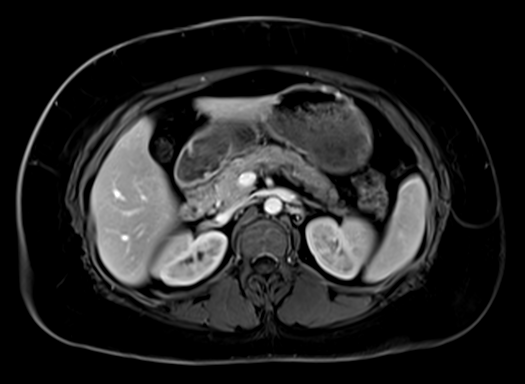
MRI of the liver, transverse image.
Portal venous phase T1 with fat suppression.
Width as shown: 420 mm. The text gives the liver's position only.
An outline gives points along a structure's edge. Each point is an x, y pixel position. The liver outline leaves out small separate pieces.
The liver's border passes through 139,117 153,118 153,124 150,128 148,151 165,179 166,185 176,202 179,212 170,228 155,246 152,268 150,271 150,281 143,285 133,285 114,278 103,261 100,248 97,243 97,238 92,229 92,182 94,179 95,169 100,165 100,161 112,146 118,142 125,128. Another part of it: 238,95 272,95 275,100 265,112 253,119 230,120 227,122 220,117 211,115 199,109 194,102 197,98 236,97.